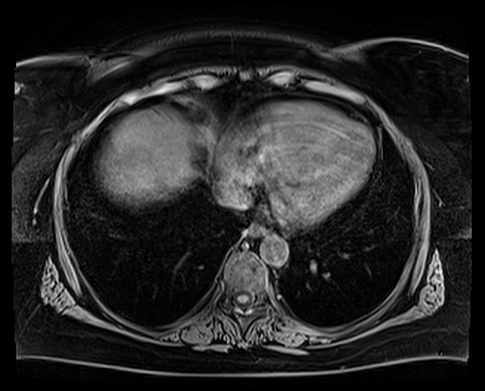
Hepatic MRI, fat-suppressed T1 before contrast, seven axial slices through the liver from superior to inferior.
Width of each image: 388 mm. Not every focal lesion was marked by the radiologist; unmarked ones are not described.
Image 1 of 7
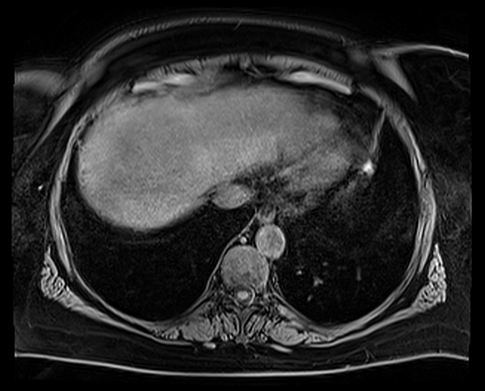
Image 2 of 7
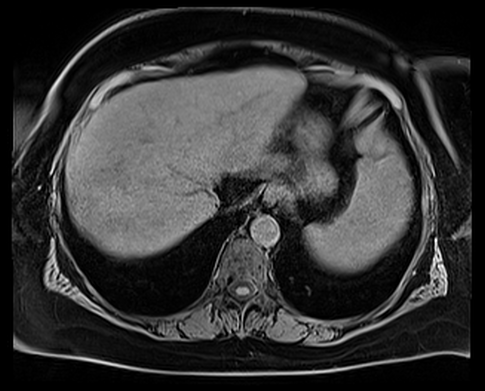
Image 3 of 7
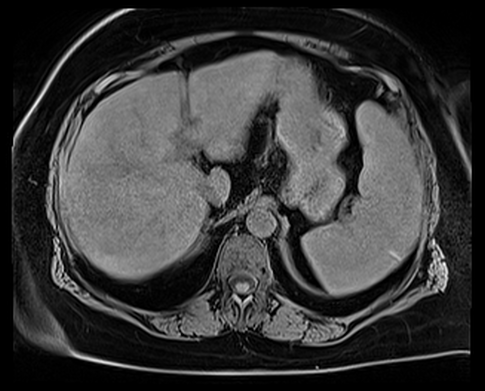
Image 4 of 7
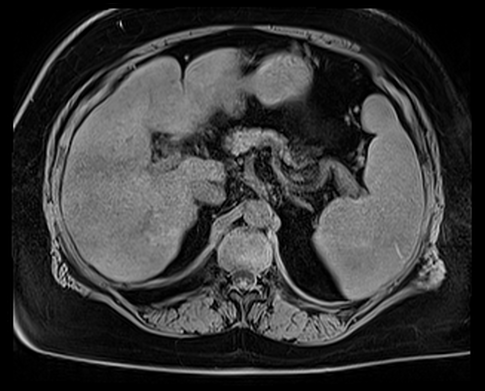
Image 5 of 7
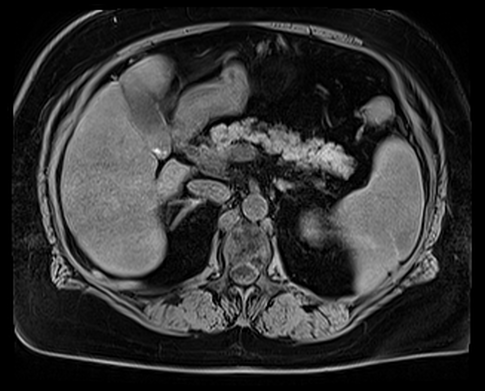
Image 6 of 7
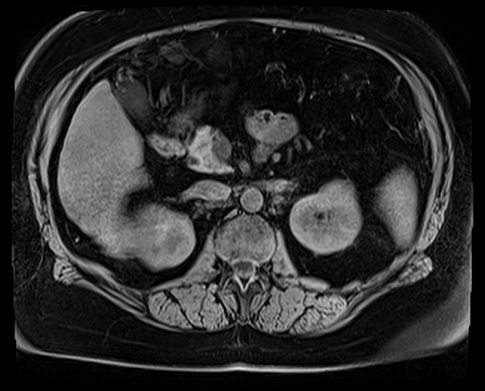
Image 7 of 7
Summary: No hepatocellular carcinoma was diagnosed in this patient. Known cirrhosis.